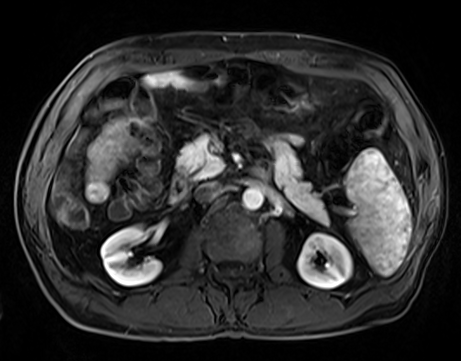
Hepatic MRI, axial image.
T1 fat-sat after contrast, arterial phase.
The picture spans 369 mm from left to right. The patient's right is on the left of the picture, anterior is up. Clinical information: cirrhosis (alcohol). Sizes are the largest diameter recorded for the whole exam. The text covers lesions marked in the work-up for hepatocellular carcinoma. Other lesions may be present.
Findings: This image shows a nodule of 2.3 cm in segment 6. It shows arterial phase hyperenhancement.
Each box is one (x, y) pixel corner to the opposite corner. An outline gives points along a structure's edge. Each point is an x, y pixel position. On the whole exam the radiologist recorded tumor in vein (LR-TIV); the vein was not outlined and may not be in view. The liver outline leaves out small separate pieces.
The outline of the nodule runs through 93,182 100,183 108,187 107,197 100,202 89,201 85,194 85,189.
Summary: Recorded as hepatocellular carcinoma.
The liver lies within (86, 118) to (138, 202).